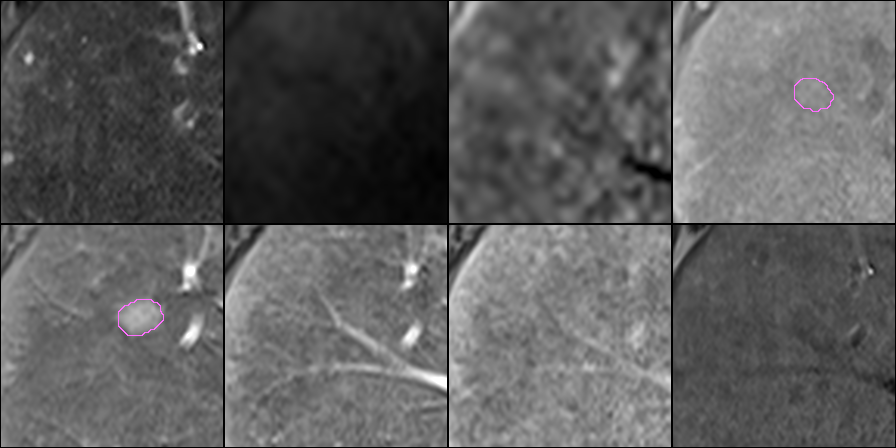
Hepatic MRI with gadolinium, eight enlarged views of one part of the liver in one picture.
Top row, left to right: fat-suppressed T2; high-b DWI; ADC map; pre-contrast T1. Bottom row: arterial phase; portal venous phase; delayed phase; T2 HASTE.
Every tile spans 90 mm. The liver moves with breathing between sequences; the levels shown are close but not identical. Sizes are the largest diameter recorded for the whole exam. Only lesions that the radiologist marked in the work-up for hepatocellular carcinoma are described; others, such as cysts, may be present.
Description: A 17 mm lesion in segment VIII is seen. It is slightly brighter than the liver on pre-contrast T1. It enhances more than the liver in the arterial phase. It has no correlate on T2, on high b-value diffusion, on the ADC map, in the portal venous phase or in the delayed phase. There is no restricted diffusion.
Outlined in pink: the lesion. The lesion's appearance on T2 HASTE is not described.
Impression: Lesion of 17 mm in segment VIII. Major features: arterial phase hyperenhancement. LR-3 (intermediate probability of malignancy). Recorded as a presumed dysplastic nodule; not diagnosed as HCC.